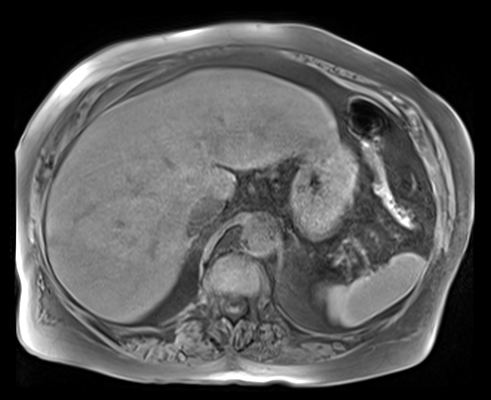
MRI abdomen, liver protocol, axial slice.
Pre-contrast T1 with fat suppression.
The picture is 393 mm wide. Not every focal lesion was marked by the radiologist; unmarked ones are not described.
Findings: A 13 mm segment VIII observation is seen. It is about isointense to the liver on pre-contrast T1. It is cut away from its widest part here.
Impression: With all sequences, the radiologist's category is LR-5, definitely HCC. HCC by imaging criteria.